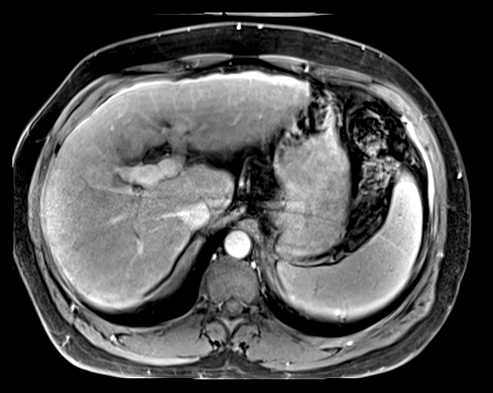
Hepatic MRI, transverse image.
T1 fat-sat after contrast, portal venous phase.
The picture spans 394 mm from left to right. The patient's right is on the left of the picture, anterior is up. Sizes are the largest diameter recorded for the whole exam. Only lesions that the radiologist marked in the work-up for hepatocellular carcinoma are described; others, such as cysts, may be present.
FINDINGS: Lesion in segment VIII. It is about isointense to the liver in the portal venous phase. An enhancing capsule in the portal venous phase was recorded for this lesion. Washout in the portal venous phase was recorded for this lesion and is subtle at most on this image.
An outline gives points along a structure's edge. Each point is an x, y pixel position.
Outline of the lesion: (95, 167) (104, 168) (109, 176) (111, 186) (106, 191) (86, 189) (82, 184) (84, 174) (88, 171) (89, 168) (92, 169).
Conclusion: Reading of the full exam: LR-5 (definitely HCC). HCC by imaging criteria.